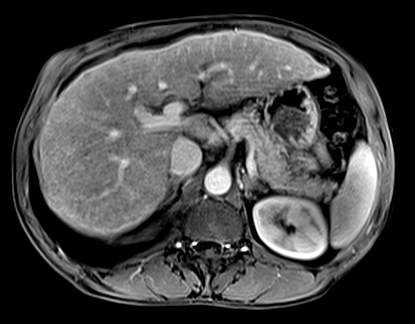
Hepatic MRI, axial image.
T1 fat-sat after contrast, delayed phase.
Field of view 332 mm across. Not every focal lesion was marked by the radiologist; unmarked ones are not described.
- Findings: This image shows a 1.1 cm segment V lesion. It is about isointense to the liver in the delayed phase and is bordered by an enhancing capsule. This slice passes off its center. Washout in the delayed phase was recorded for this lesion and is subtle at most on this image.
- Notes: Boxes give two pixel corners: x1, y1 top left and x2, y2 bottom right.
- Position: The lesion lies within x1=83 y1=71 x2=92 y2=79.
- Impression: With all sequences, the radiologist's category is LI-RADS category LR-5 (definitely HCC). Diagnosed as hepatocellular carcinoma on imaging.